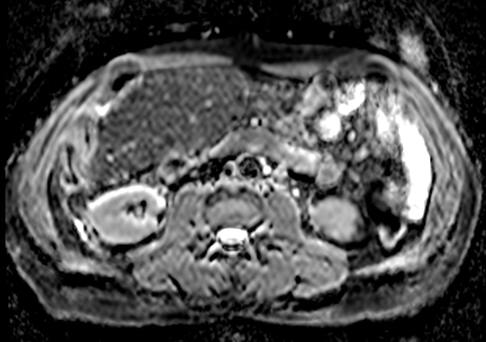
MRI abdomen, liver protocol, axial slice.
ADC map.
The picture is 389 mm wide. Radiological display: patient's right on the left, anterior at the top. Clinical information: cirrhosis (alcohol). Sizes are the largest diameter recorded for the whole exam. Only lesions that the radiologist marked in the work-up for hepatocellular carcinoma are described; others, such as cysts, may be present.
Conclusion: No HCC was found on this exam.